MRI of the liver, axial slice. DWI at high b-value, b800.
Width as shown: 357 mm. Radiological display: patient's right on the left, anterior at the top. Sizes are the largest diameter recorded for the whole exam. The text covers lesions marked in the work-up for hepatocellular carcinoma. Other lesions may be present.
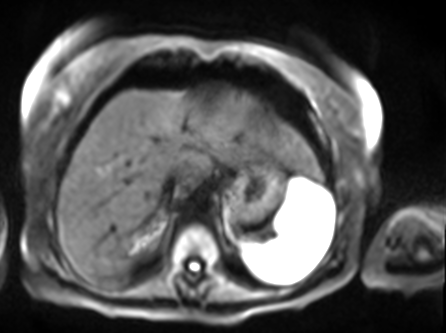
- Findings: 12 mm segment VIII lesion. It is slightly brighter than the liver on high b-value diffusion.
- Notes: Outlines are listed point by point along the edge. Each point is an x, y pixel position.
- Position: Outline of the lesion: (102, 165) (108, 165) (110, 167) (110, 173) (106, 177) (102, 177) (96, 171) (96, 169).
- Impression: Reading of the full exam: LI-RADS category LR-4 (probably HCC). Biopsy: moderately differentiated hepatocellular carcinoma.